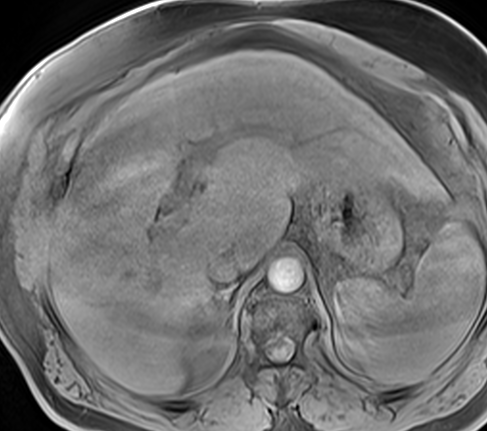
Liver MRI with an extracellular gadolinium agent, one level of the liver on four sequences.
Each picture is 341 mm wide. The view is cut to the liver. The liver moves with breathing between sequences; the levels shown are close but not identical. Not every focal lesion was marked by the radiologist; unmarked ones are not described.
(1/4) Unenhanced T1 fat-sat.
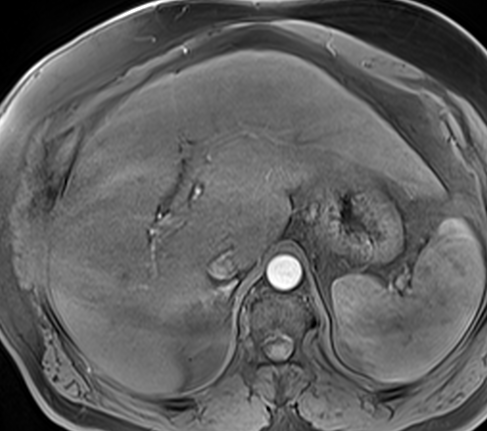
(2/4) Fat-suppressed T1, arterial phase.
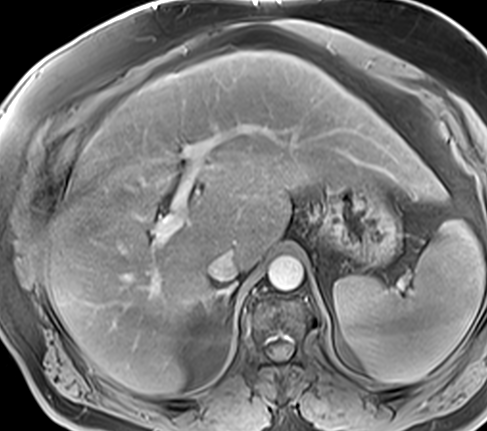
(3/4) T1 fat-sat after contrast, portal venous phase.
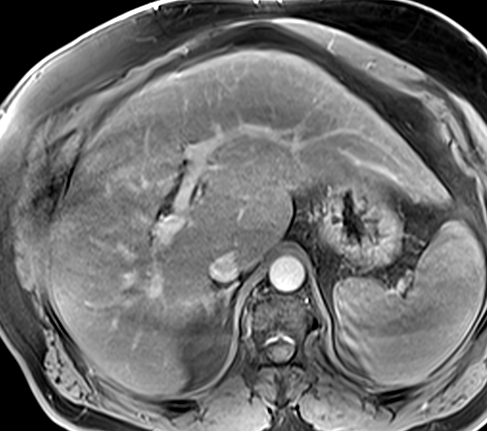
(4/4) Fat-suppressed T1, delayed phase.
{"impression": "This patient had no HCC. Background: cirrhosis."}